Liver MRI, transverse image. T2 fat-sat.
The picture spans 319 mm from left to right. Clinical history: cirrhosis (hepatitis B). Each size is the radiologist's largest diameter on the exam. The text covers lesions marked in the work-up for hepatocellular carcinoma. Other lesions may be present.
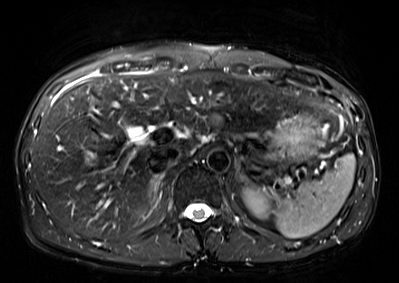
- Findings: 18 mm nodule in segment III. It is slightly brighter than the liver on T2.
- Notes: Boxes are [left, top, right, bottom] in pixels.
- Position: The nodule lies within [211, 114, 223, 128].
- Impression: Reading of the full exam: LR-5, definitely HCC. Tissue diagnosis: moderately differentiated HCC.